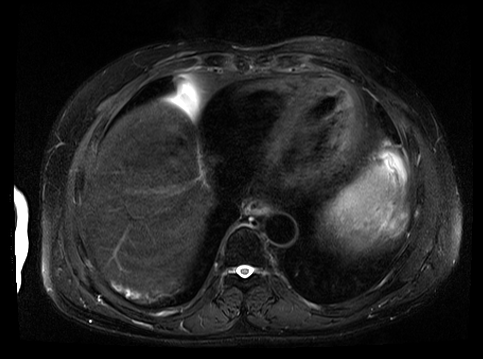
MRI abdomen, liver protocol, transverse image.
T2 fat-sat.
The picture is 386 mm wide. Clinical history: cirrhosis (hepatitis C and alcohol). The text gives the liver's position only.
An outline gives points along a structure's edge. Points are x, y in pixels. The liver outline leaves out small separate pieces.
The liver's border passes through 146,107 170,108 183,119 189,128 193,139 197,174 202,185 203,193 203,200 198,212 194,230 178,271 166,283 153,288 140,287 123,278 107,273 99,264 89,236 90,177 92,170 100,158 107,138 113,129 131,114.